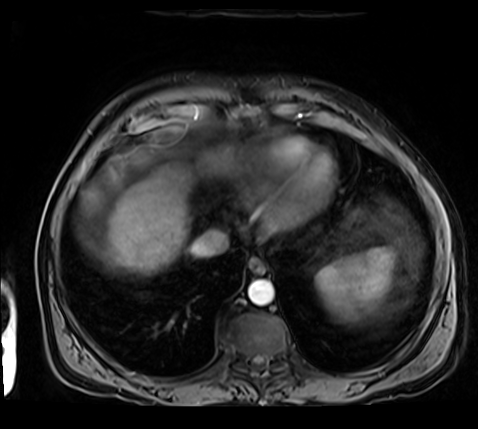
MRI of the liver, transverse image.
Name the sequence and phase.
T1 fat-sat after contrast, arterial phase.
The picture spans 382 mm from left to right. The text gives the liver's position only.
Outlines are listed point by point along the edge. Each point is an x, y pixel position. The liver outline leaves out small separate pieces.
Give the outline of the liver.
The liver's border passes through 229,152 231,152 234,157 235,166 233,168 225,171 198,172 192,178 182,201 182,234 180,242 171,255 157,266 133,265 121,261 113,246 112,221 117,205 126,192 137,183 154,177 168,168 177,167 181,170 192,170 212,154.